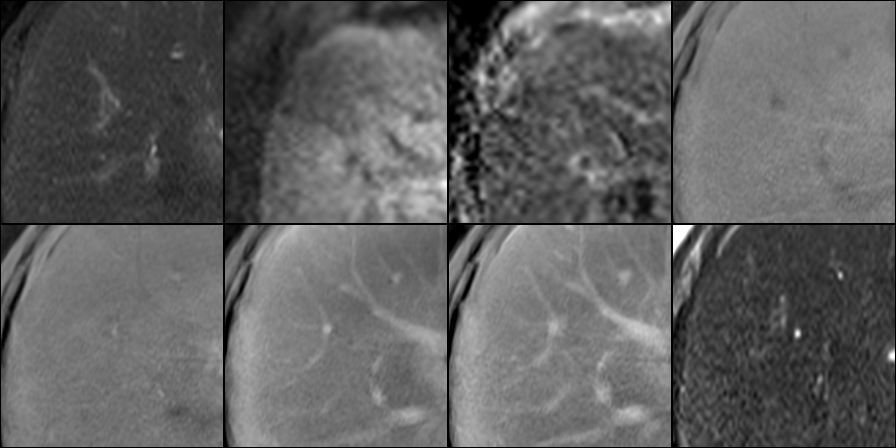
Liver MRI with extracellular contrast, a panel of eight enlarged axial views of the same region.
Tiles from left to right. Upper row: fat-suppressed T2; high-b DWI; ADC map; pre-contrast T1. Lower row: arterial phase; portal venous phase; delayed phase; T2 HASTE.
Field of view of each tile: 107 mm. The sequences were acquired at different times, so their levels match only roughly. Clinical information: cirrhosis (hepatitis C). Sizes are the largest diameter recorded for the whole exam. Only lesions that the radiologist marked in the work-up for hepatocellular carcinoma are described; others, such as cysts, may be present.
There is a 22 mm nodule in segment 8. It is about isointense to the liver on pre-contrast T1. It cannot be told from the liver on T2, on high b-value diffusion, on the ADC map, in the arterial phase, in the portal venous phase or in the delayed phase. No restricted diffusion is seen. It is cut away from its widest part on these views.
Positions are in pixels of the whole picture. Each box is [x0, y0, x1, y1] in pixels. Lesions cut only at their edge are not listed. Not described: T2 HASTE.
Position of the nodule on the pre-contrast T1 tile: [745, 82, 771, 112]. LR-3, intermediate probability of malignancy. Biopsy: dysplastic nodule.